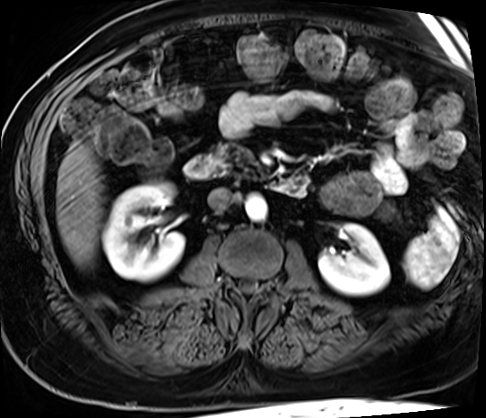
Liver MRI, axial slice.
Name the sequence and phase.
Fat-suppressed T1, arterial phase.
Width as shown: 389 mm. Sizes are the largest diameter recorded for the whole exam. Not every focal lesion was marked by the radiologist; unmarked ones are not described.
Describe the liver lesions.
This patient had no HCC. Chronic liver disease without cirrhosis.
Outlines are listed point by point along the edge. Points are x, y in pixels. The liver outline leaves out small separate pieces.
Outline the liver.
The outline of the liver runs through 75,142 85,142 89,145 99,168 102,181 101,206 96,227 95,245 92,259 89,266 86,268 80,268 71,255 65,243 57,218 58,178 68,151.